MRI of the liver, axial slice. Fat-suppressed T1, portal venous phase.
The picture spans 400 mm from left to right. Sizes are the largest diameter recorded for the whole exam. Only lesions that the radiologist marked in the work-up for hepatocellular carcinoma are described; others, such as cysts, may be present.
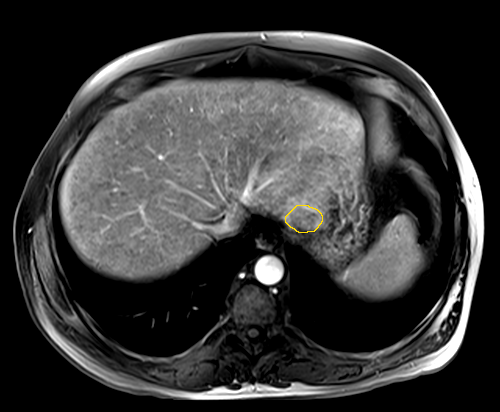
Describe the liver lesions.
There is a lesion of 28 mm in segment 2. It shows washout in the portal venous phase. An enhancing capsule in the portal venous phase was recorded for this lesion.
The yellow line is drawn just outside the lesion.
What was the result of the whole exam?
With all sequences, the radiologist's category is LR-5 (definitely HCC). Diagnosed as hepatocellular carcinoma on imaging.